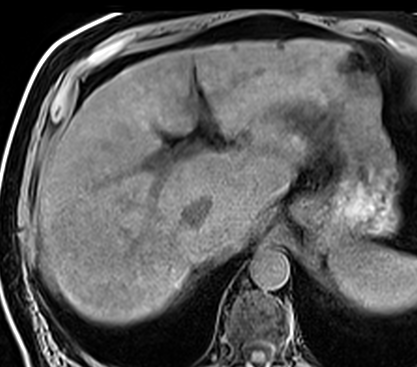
MRI of the liver with gadolinium, one level of the liver on seven sequences.
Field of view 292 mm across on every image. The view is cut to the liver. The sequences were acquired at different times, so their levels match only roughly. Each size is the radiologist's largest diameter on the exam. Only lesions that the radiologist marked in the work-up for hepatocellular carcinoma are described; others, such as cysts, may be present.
1. Pre-contrast T1 with fat suppression. The observation of 28 mm in segment 7 has no correlate on pre-contrast T1.
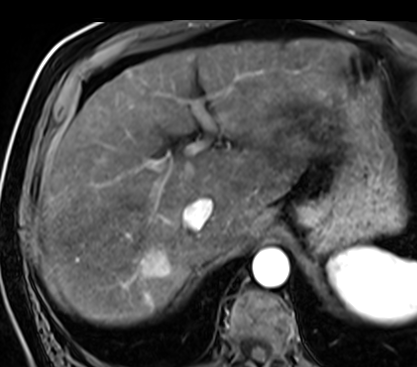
2. Fat-suppressed T1, arterial phase. The observation enhances more than the liver in the arterial phase.
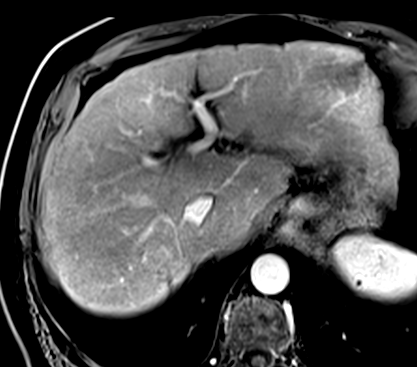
3. Fat-suppressed T1, portal venous phase. The observation has nearly the same signal as the liver in the portal venous phase and has no enhancing capsule.
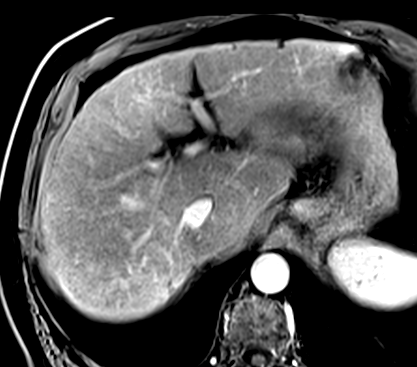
4. Fat-suppressed T1, delayed phase. The observation shows subtle washout in the delayed phase.
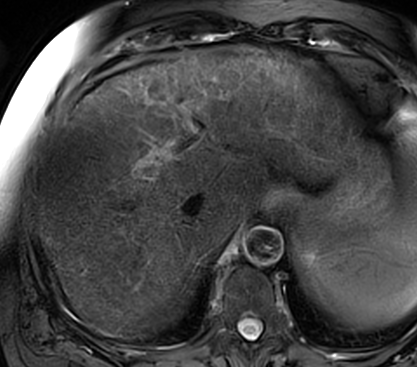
5. Fat-suppressed T2. The observation is mildly hyperintense on T2.
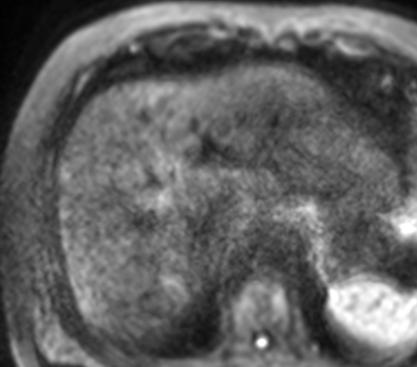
6. DWI at high b-value (b = 800 s/mm²). The observation cannot be told from the liver on high b-value diffusion.
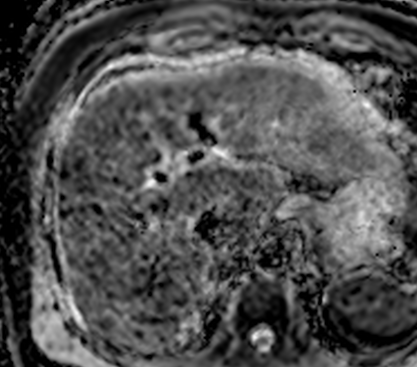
7. Apparent diffusion coefficient map. The observation has no correlate on the ADC map.
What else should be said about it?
No restricted diffusion is seen.
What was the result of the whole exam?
28 mm segment 7 observation. LI-RADS LR-5. Biopsy showed well differentiated hepatocellular carcinoma.